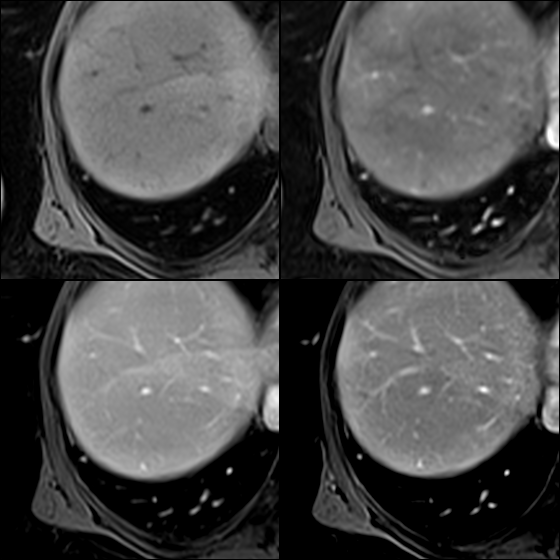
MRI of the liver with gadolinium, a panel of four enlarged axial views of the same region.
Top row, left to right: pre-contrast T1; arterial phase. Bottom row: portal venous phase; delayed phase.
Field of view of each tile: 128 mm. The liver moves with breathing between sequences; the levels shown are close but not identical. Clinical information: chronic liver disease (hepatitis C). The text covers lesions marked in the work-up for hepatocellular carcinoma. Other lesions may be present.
No hepatocellular carcinoma was diagnosed in this patient.